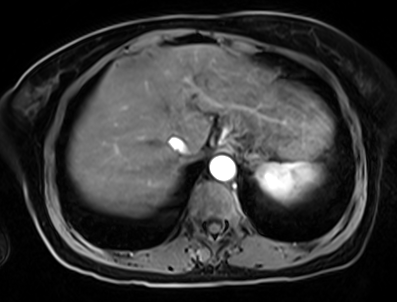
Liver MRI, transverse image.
Arterial phase T1 with fat suppression.
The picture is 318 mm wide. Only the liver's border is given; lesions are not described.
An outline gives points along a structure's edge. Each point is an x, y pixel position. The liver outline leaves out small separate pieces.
The liver's border passes through 202,47 217,48 242,63 264,70 276,83 286,85 305,93 313,99 329,120 328,144 325,153 310,159 292,158 281,155 269,148 251,128 236,115 224,111 208,110 194,104 191,107 209,120 209,126 205,138 195,149 192,149 185,139 179,134 171,133 166,138 166,145 179,156 180,160 177,166 177,177 170,189 161,198 143,207 129,208 102,202 87,194 76,180 73,170 73,154 86,115 102,84 110,73 116,66 147,52 173,51.